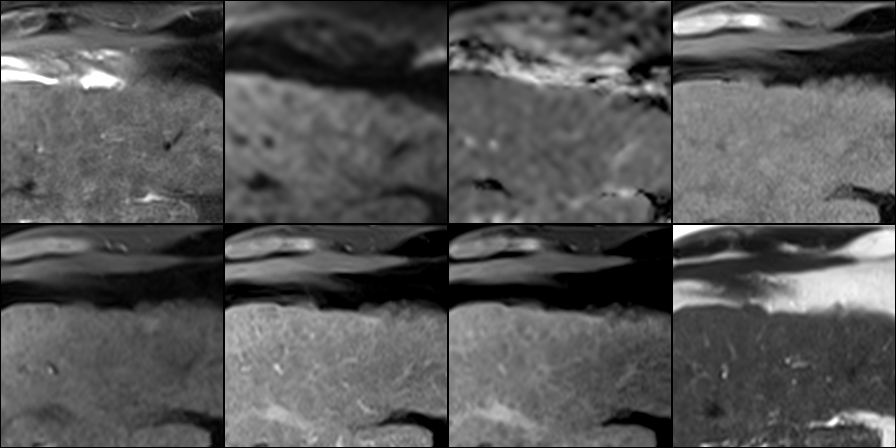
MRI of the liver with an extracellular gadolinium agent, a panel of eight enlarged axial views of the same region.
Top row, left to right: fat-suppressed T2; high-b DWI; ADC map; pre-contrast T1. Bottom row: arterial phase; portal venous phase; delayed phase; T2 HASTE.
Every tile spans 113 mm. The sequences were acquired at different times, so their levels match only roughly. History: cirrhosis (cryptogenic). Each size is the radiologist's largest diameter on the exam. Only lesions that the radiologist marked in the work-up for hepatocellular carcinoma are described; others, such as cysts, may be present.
FINDINGS: This image shows a lesion of 1.0 cm in segment 2. It shows arterial phase hyperenhancement. It is not visible on T2, on the ADC map, on pre-contrast T1, in the portal venous phase or in the delayed phase. Seen only after contrast and without washout or capsule, it fits nodule-like arterial phase hyperenhancement (NAPH).
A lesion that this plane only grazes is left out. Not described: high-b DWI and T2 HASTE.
IMPRESSION: Lesion of 1.0 cm in segment 2. Major features: arterial phase hyperenhancement. LI-RADS category LR-3 (intermediate probability of malignancy). Recorded as a presumed dysplastic nodule; not diagnosed as HCC.